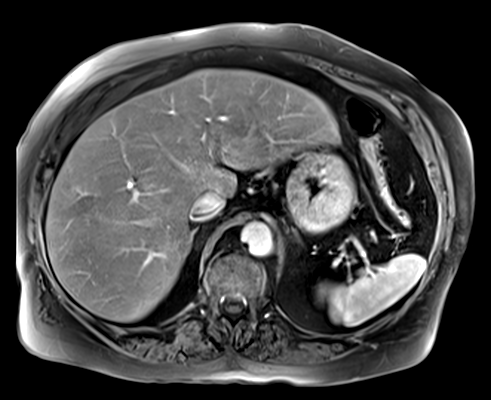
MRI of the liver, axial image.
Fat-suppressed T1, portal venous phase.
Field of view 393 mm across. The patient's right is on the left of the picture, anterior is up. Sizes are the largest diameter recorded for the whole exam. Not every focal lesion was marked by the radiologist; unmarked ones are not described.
- Findings: This image shows a 1.3 cm segment VIII observation. It has nearly the same signal as the liver in the portal venous phase and has an enhancing capsule. It is cut away from its widest part here. The radiologist also recorded washout in the portal venous phase, which is at most subtle on this image. This image shows a 1.2 cm segment VI observation. It is darker than the liver in the portal venous phase (washout). An enhancing capsule in the portal venous phase was recorded for this lesion.
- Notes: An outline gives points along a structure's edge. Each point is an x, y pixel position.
- Position: The outline of the observation in segment VIII runs through 149,185 155,186 155,191 153,193 147,192 147,187. The outline of the observation in segment VI runs through 178,243 184,243 186,246 186,252 183,255 179,253.
- Impression: Whole exam. The observation in segment VIII: LR-5, HCC by imaging. The observation in segment VI: LR-5, HCC by imaging.